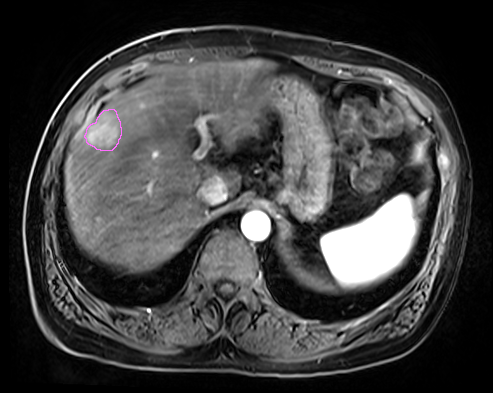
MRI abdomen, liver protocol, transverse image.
T1 fat-sat after contrast, arterial phase.
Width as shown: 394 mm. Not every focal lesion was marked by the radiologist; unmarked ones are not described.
FINDINGS: A lesion of 35 mm in segment 8 is seen. It is hyperenhancing in the arterial phase.
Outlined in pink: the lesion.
Conclusion: Reading of the full exam: LI-RADS LR-5. Tissue diagnosis: well differentiated HCC.